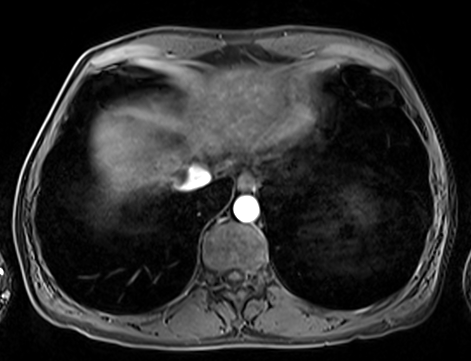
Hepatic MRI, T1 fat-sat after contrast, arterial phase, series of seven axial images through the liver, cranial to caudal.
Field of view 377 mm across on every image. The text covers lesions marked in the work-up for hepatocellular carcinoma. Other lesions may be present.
(1/7)
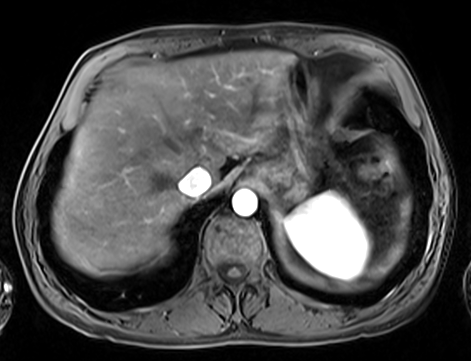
(2/7)
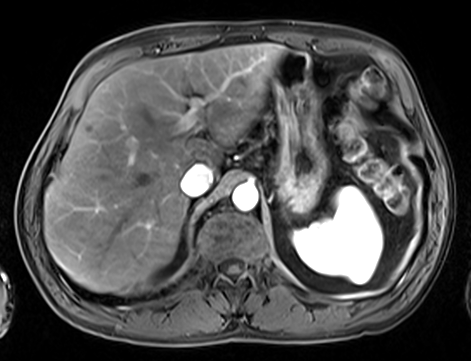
(3/7)
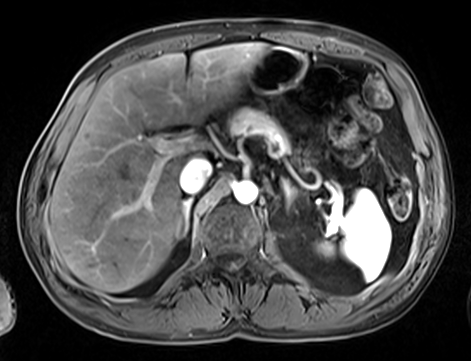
(4/7)
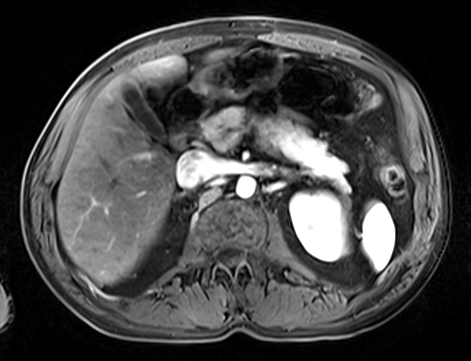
(5/7)
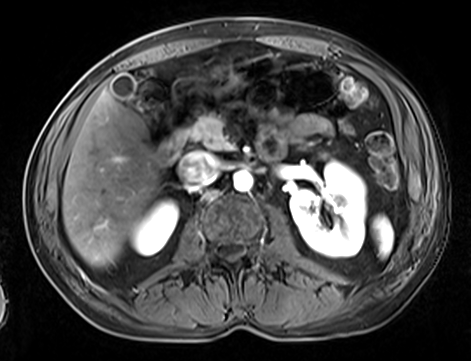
(6/7)
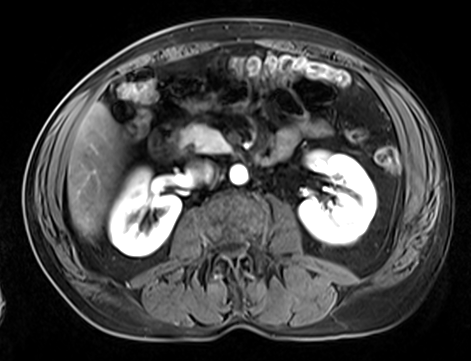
(7/7)
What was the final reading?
This patient had no HCC. No cirrhosis was recorded.